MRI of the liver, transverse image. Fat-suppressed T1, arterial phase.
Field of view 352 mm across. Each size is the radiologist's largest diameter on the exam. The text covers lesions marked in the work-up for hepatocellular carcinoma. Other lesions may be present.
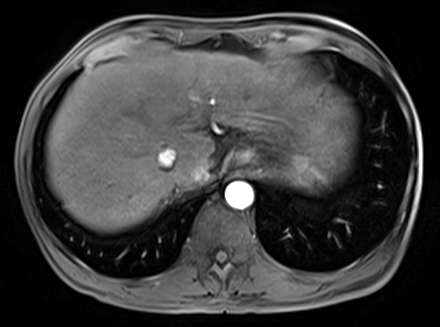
Reading: There is a 1.7 cm nodule in segment 1. It is hyperenhancing in the arterial phase.
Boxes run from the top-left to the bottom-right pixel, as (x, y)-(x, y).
Bounding box of the nodule: (193, 168)-(209, 182).
Conclusion: With all sequences, the radiologist's category is LR-5 (definitely HCC). Diagnosed as hepatocellular carcinoma on imaging.